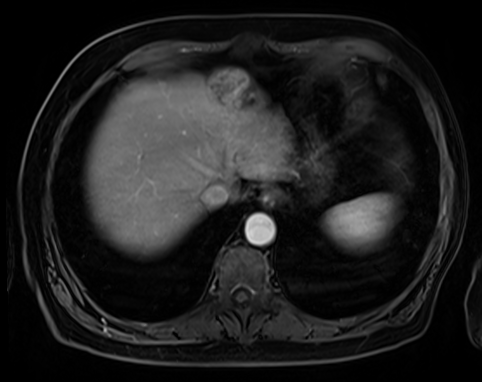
MRI abdomen, liver protocol, axial image.
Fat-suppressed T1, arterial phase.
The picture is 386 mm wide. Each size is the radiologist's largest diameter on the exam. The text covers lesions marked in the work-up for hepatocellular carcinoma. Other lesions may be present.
{"findings": "A 6.2 cm mass in segments 2 and 3 is seen. It is darker than the liver in the arterial phase. It is cut away from its widest part here. Arterial phase hyperenhancement was recorded for this lesion but is not obvious on this image.",
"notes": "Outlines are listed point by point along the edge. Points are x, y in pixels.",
"position": "The outline of the mass runs through 223,68 243,70 268,98 268,101 265,105 257,110 241,110 224,105 209,95 207,91 208,79 214,72.", "impression": "Reading of the full exam: LR-5, definitely HCC. Diagnosed as hepatocellular carcinoma on imaging."}